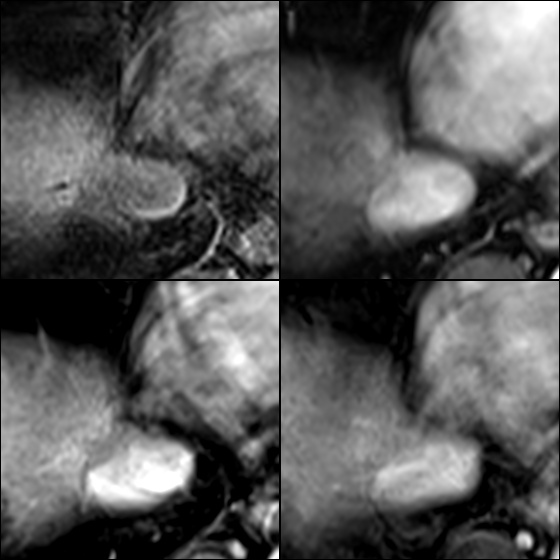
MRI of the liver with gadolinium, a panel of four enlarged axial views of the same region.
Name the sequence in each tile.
Top row, left to right: pre-contrast T1; arterial phase. Bottom row: portal venous phase; delayed phase.
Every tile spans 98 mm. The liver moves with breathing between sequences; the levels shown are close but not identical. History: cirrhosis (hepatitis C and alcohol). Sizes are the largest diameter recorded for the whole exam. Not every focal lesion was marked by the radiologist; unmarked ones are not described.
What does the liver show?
A lesion of 12 mm in segment 4 is seen. It shows arterial phase hyperenhancement. It has no correlate on pre-contrast T1, in the portal venous phase or in the delayed phase.
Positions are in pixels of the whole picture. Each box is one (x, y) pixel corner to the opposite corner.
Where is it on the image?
Position of the lesion on the arterial phase tile: (365, 129) to (389, 160).
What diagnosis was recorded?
Lesion of 12 mm in segment 4. Major LI-RADS features recorded: arterial phase hyperenhancement. LI-RADS category LR-4 (probably HCC). The major features alone give LR-3; ancillary features allow a step up to LR-4. The radiologist's working diagnosis was a dysplastic nodule.